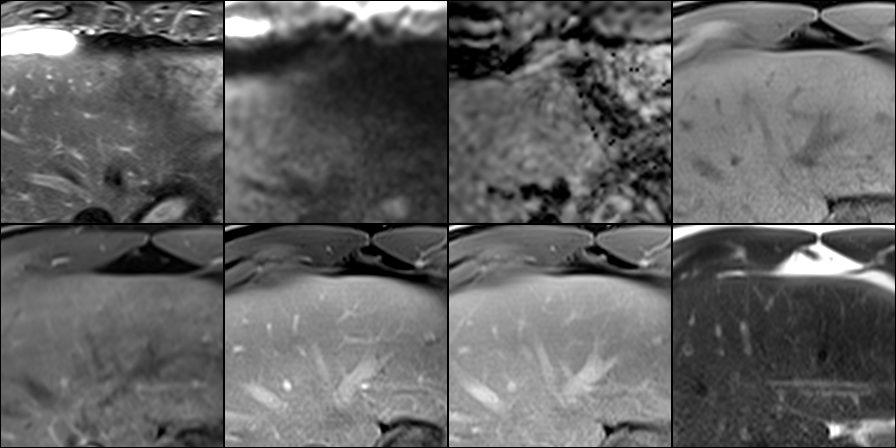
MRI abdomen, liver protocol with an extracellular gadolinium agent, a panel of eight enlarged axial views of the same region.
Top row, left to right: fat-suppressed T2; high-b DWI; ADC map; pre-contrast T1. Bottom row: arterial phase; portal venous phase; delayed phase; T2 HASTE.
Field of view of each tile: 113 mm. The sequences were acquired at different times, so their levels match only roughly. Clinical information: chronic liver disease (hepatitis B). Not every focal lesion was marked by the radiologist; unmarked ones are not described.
Impression: This patient had no HCC.